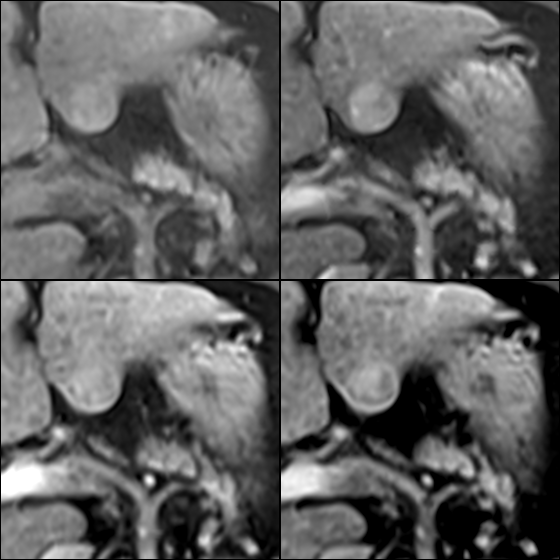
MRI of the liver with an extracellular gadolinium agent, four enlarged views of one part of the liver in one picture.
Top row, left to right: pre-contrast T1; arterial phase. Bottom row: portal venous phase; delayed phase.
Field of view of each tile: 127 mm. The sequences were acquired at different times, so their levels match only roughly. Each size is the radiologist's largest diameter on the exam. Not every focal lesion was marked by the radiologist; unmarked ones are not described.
FINDINGS: There is a lesion of 25 mm in segment 3. It is brighter than the liver on pre-contrast T1. It is brighter than the liver in the arterial phase. It is about isointense to the liver in the portal venous phase. It is brighter than the liver in the delayed phase and is bordered by an enhancing capsule. Washout was recorded for this lesion and is subtle at most on these views.
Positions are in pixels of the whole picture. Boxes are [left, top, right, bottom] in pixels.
Position of the lesion on the arterial phase tile: [352, 85, 395, 131].
Conclusion: 25 mm lesion in segment 3. Major features: arterial phase hyperenhancement, washout and an enhancing capsule. Further features on the exam: fat in the lesion. LR-5 (definitely HCC). HCC by imaging criteria.